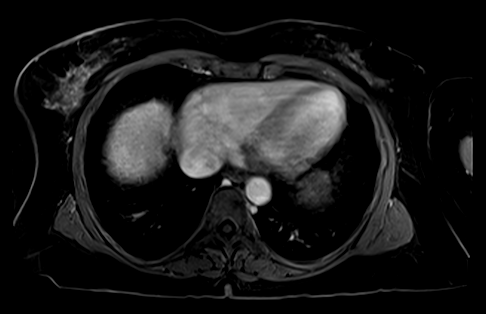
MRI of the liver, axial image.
T1 fat-sat after contrast, portal venous phase.
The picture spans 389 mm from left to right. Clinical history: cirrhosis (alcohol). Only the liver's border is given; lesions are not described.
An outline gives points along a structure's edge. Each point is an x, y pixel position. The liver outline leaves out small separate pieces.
The outline of the liver runs through 149,101 169,104 174,114 174,133 172,135 169,162 160,171 150,177 137,178 126,183 122,183 114,178 109,169 105,156 106,142 117,120 127,110.